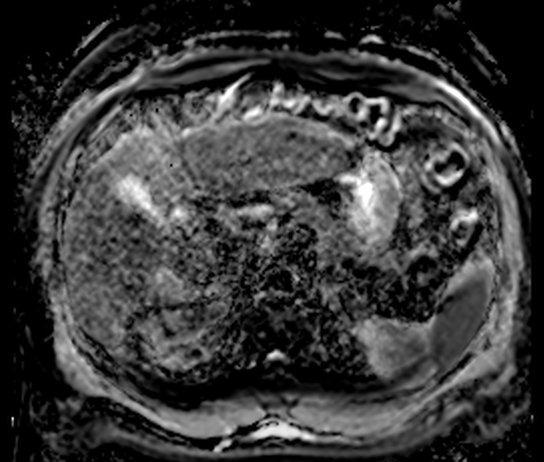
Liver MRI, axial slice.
Apparent diffusion coefficient map.
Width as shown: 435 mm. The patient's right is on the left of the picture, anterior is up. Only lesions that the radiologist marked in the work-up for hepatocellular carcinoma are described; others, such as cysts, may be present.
Findings: 32 mm segment VI observation. It is visible on the ADC map.
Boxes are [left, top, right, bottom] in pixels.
Position of the observation: [156, 267, 185, 302].
Impression: With all sequences, the radiologist's category is LI-RADS LR-5. Diagnosed as hepatocellular carcinoma on imaging.